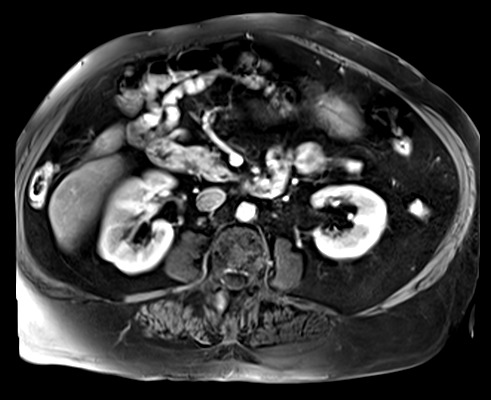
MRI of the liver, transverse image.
T1 fat-sat after contrast, portal venous phase.
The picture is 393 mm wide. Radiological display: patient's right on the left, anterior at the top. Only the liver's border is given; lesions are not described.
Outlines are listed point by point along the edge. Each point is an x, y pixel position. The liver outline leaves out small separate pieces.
The liver's border passes through (109, 139) (113, 139) (116, 150) (126, 165) (123, 170) (113, 178) (112, 184) (100, 204) (97, 215) (86, 231) (85, 240) (82, 243) (80, 250) (71, 252) (58, 241) (50, 225) (49, 208) (47, 206) (49, 202) (49, 191) (61, 175) (90, 147).